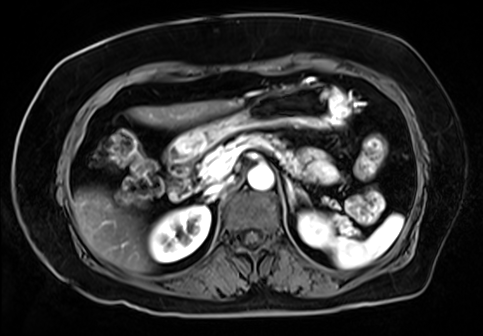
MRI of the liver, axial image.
Arterial phase T1 with fat suppression.
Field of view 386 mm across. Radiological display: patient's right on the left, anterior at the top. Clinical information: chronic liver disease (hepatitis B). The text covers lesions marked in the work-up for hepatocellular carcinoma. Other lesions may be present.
- Impression: No HCC was found on this exam.
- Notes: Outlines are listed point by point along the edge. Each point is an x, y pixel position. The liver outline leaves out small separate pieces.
Liver outline: 87,192 104,195 110,202 113,209 120,210 138,221 140,244 151,263 151,266 148,269 131,269 117,264 108,259 91,243 81,226 75,202 76,193 82,194. A separate part of the liver in this plane: 242,99 243,102 241,104 211,114 201,120 183,125 167,126 146,123 132,114 133,110 141,107 162,108 212,102 232,102.